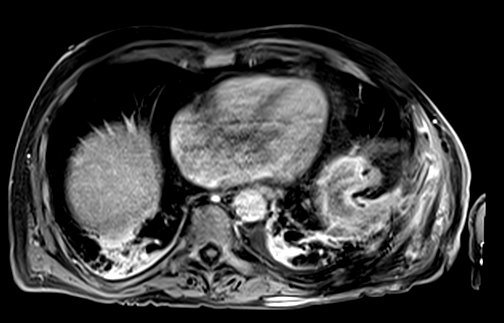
MRI of the liver, transverse image.
Delayed phase T1 with fat suppression.
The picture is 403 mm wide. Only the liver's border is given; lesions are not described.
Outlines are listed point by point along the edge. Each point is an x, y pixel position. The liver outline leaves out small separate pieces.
The outline of the liver runs through (118, 125) (132, 125) (142, 129) (149, 137) (153, 138) (160, 145) (160, 190) (147, 215) (140, 224) (137, 225) (127, 237) (115, 240) (113, 238) (94, 235) (76, 220) (71, 211) (71, 203) (65, 181) (65, 169) (68, 166) (71, 155) (81, 143) (94, 135) (100, 129) (105, 127) (115, 127).